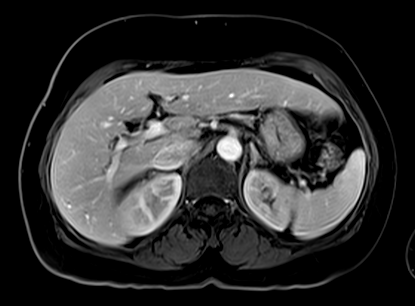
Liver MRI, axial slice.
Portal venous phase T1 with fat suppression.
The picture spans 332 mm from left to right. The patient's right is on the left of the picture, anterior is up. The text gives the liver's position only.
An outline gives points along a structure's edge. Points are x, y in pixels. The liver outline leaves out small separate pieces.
The liver's border passes through 207,71 254,71 279,74 291,80 297,80 318,90 319,93 332,102 306,112 279,110 267,111 265,113 258,114 243,114 241,116 204,116 191,120 186,123 191,126 218,131 218,139 214,148 208,154 185,168 176,171 172,175 143,185 132,191 131,198 129,200 128,219 126,221 126,234 122,242 118,245 104,242 93,234 88,233 73,224 62,212 50,192 50,153 56,141 56,136 71,111 94,89 102,87 123,75.